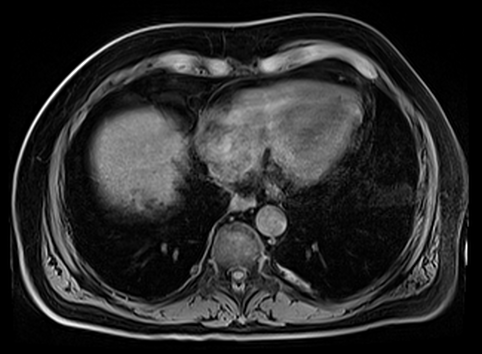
Hepatic MRI, pre-contrast T1 with fat suppression, eight axial slices through the liver from superior to inferior.
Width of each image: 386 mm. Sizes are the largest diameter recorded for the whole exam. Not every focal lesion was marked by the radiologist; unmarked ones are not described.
1.
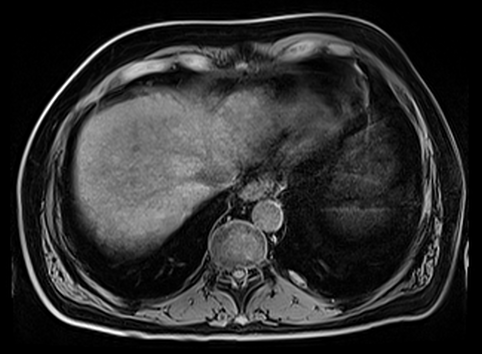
2. A 9 mm segment 8 lesion is hyperintense on pre-contrast T1. A 12 mm segment 4 lesion is darker than the liver on pre-contrast T1.
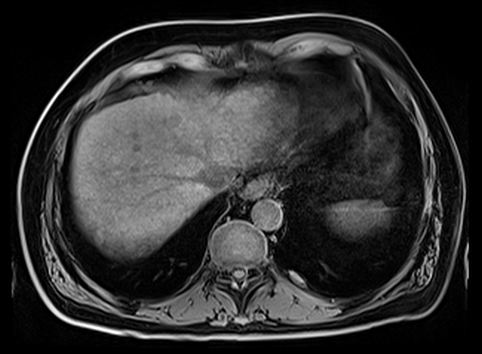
3. The lesion in segment 8 is seen again. The lesion in segment 4 is seen again.
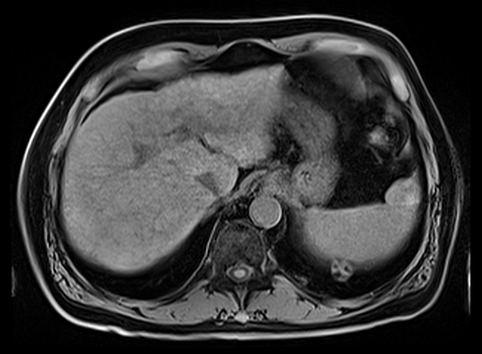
4.
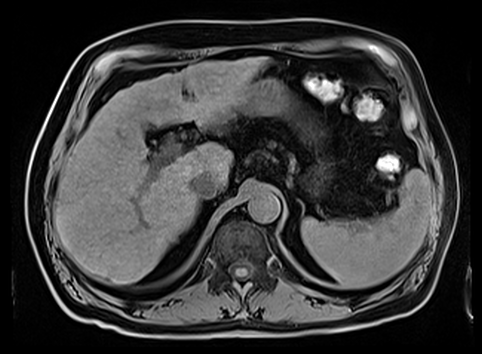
5. A 10 mm lesion in segment 3 has low signal on pre-contrast T1.
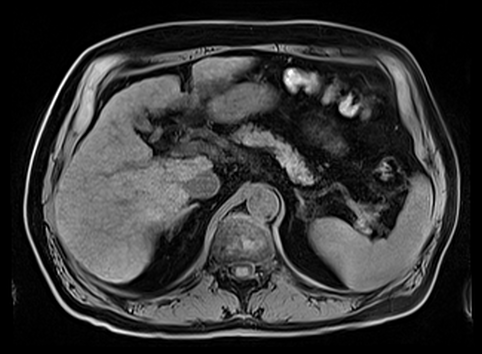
6.
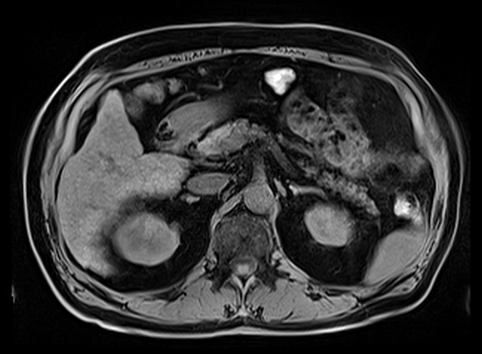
7.
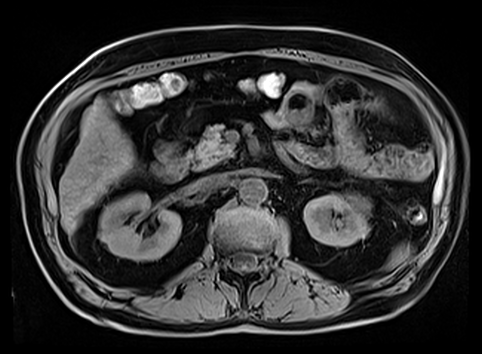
8.
- Impression: Three lesions marked on this exam: 12 mm lesion in segment 4, LR-5, HCC by imaging; 9 mm segment 8 lesion, LR-3, presumed dysplastic nodule; lesion of 10 mm in segment 3, LR-5, HCC by imaging. Recorded pattern: multiple tumors; Barcelona criteria: early stage. Background: cirrhosis. The radiologist recorded extensive cirrhotic distortion, a nodular contour and varices as a sign of portal hypertension.